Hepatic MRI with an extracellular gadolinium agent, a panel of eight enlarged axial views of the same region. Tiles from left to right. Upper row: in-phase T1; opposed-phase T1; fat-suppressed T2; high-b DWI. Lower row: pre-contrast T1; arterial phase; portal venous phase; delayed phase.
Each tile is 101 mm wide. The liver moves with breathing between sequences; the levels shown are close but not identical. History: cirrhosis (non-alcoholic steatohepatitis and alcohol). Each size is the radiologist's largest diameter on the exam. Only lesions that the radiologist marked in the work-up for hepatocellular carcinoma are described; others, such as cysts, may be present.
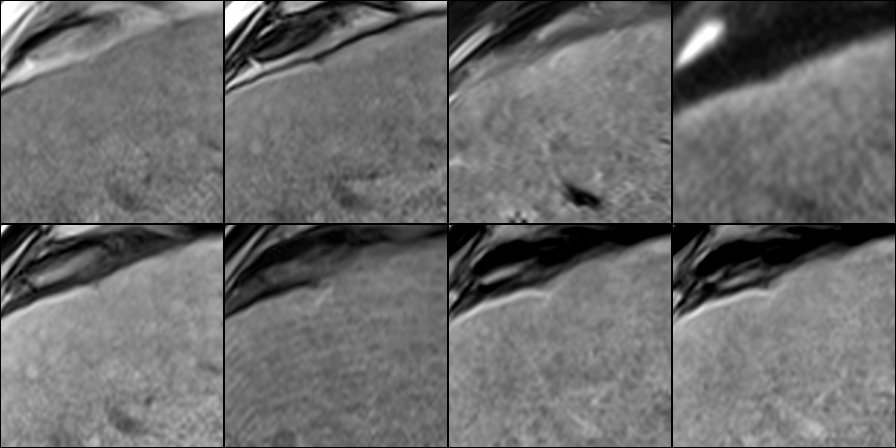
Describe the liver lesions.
No HCC was found on this exam.